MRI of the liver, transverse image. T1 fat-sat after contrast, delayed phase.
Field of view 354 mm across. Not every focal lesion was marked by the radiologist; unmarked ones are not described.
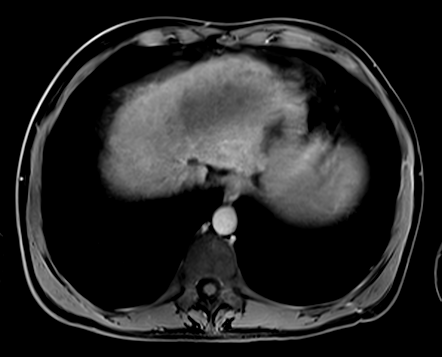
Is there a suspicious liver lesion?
No hepatocellular carcinoma was diagnosed in this patient. Background: cirrhosis.